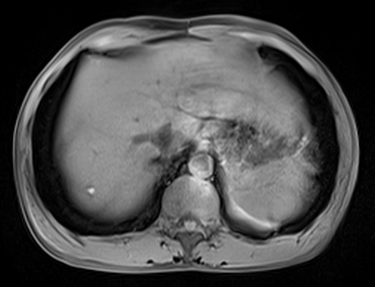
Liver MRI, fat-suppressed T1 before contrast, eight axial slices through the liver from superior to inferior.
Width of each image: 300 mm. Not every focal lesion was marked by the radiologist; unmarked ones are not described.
Image 1: A nodule of 10 mm in segment VII has high signal on pre-contrast T1.
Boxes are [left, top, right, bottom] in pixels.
The nodule in segment VII lies within [86, 185, 94, 194].
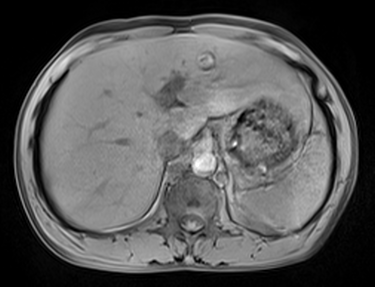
Image 2: An 18 mm segment II nodule is about isointense to the liver on pre-contrast T1. The 18 mm nodule in segment II lies within [197, 50, 215, 70].
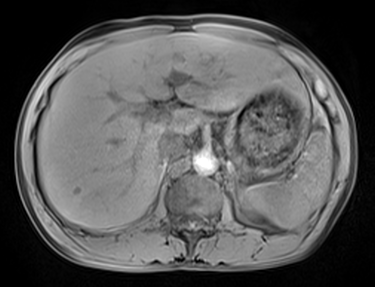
Image 3: A 12 mm segment II nodule is hypointense on pre-contrast T1. The 12 mm nodule in segment II lies within [173, 53, 184, 62]. The 18 mm nodule in segment II is seen again. Bounding box of the 18 mm nodule in segment II: [200, 53, 211, 64].
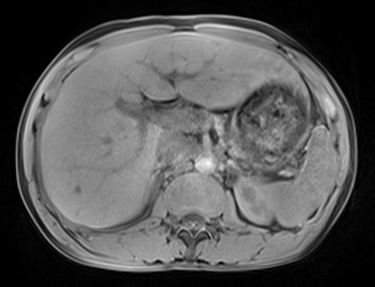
Image 4: A 14 mm segment V nodule is about isointense to the liver on pre-contrast T1. Bounding box of the nodule in segment V: [113, 118, 123, 132].
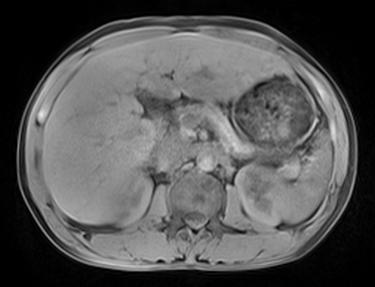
Image 5
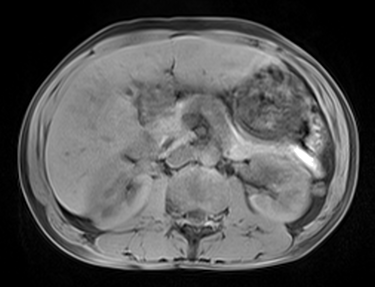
Image 6
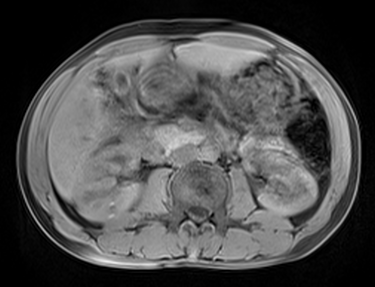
Image 7
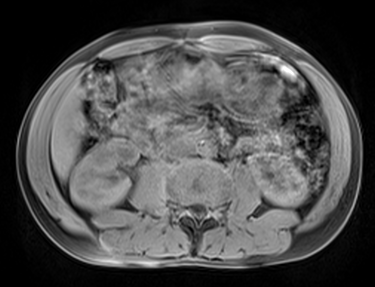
Image 8
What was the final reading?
Marked on the whole exam (four): nodule of 10 mm in segment VII, LR-5, HCC by imaging; 18 mm nodule in segment II, LR-5, HCC by imaging; 14 mm segment V nodule, LR-5, HCC by imaging; 12 mm nodule in segment II, LR-5, HCC by imaging. Recorded pattern: multiple tumors; Barcelona criteria: beyond early stage. Background: cirrhosis. Background liver as recorded for the exam: mild cirrhotic distortion.